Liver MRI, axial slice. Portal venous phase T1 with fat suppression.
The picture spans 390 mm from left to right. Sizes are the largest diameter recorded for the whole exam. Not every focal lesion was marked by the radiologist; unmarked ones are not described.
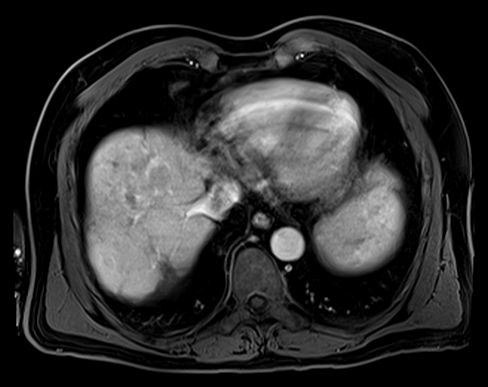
{"findings": "A 70 mm segment 8 lesion is seen. It is partly darker than the liver in the portal venous phase (subtle washout) and is bordered by an enhancing capsule.",
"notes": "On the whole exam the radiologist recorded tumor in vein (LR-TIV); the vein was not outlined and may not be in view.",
"impression": "Recorded diagnosis: HCC."}